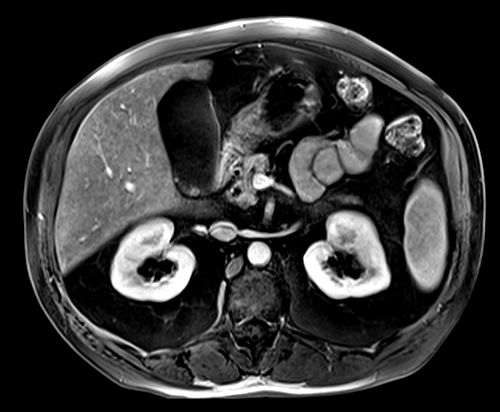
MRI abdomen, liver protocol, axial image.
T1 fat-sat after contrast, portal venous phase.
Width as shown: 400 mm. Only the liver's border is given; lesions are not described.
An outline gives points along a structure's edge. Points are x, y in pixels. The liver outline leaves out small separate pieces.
Liver outline: 187,58 205,58 206,67 203,71 203,76 178,76 159,92 158,125 159,132 161,134 161,142 164,148 167,165 173,171 176,179 196,199 217,199 223,208 223,215 210,215 204,212 164,212 154,217 148,217 145,220 129,226 122,235 108,247 108,249 99,250 88,259 81,268 65,270 63,268 62,254 63,185 65,183 66,173 70,162 71,141 76,129 88,114 88,111 99,99 116,90 133,76 142,72 152,71 155,68 164,66 171,61 180,61.